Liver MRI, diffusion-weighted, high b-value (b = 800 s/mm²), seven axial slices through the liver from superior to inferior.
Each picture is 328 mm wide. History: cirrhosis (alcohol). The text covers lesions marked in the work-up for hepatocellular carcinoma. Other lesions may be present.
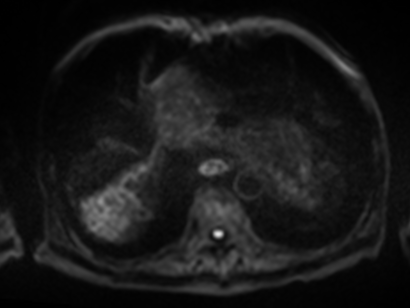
(1/7)
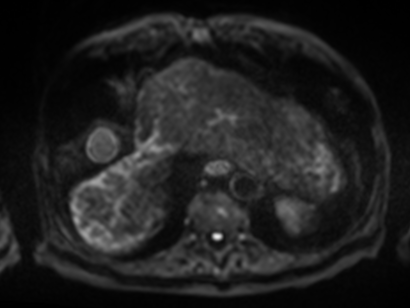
(2/7)
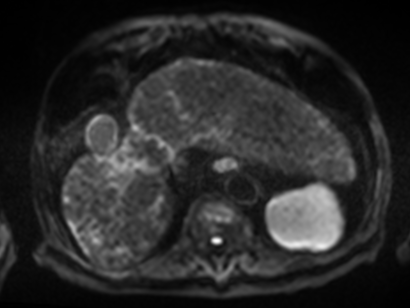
(3/7)
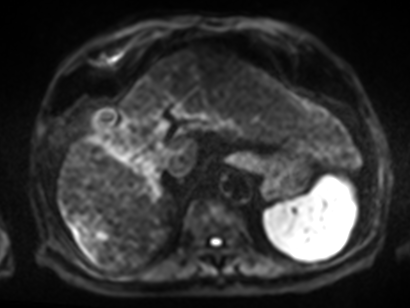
(4/7) A lesion of 13 mm in segment 7 has high signal on high b-value diffusion.
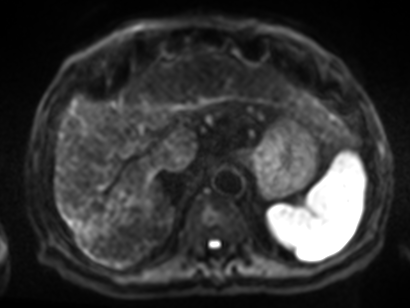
(5/7)
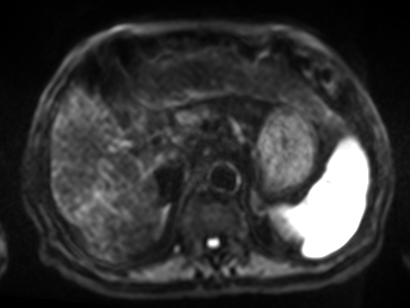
(6/7)
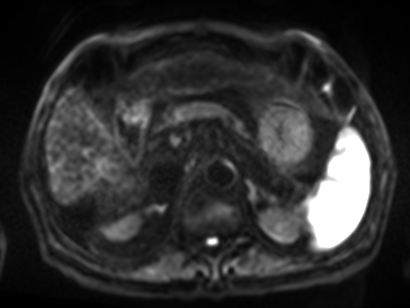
(7/7)
{"impression": "Marked on the whole exam (one): 13 mm segment 7 lesion, LR-5, biopsy-proven HCC. Single tumor, very early stage by the Barcelona criteria. Background liver as recorded for the exam: extensive cirrhotic distortion, a nodular contour and varices as a sign of portal hypertension."}